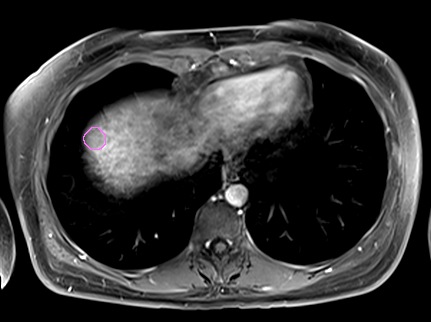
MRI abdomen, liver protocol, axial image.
T1 fat-sat after contrast, delayed phase.
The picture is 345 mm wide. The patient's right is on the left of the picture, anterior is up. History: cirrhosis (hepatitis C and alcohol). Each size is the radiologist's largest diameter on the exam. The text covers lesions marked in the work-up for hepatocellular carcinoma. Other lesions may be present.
Findings: This image shows a 16 mm lesion in segment VIII. It washes out in the delayed phase and shows no capsule.
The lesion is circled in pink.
Conclusion: On the whole exam it was read as LR-5 (definitely HCC). HCC by imaging criteria.